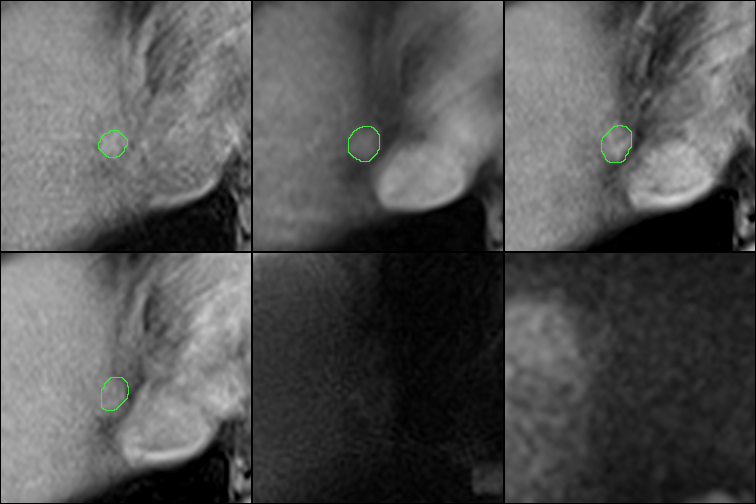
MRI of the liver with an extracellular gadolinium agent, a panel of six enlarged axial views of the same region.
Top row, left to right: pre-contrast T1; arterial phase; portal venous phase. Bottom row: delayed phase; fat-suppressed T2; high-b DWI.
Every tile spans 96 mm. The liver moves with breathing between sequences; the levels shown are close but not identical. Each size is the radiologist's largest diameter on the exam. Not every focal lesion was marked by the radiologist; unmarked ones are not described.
Reading: This image shows a 16 mm segment 8 observation. It is brighter than the liver on pre-contrast T1. It is hyperintense in the arterial phase. It is brighter than the liver in the portal venous phase. It is darker than the liver in the delayed phase (washout). It is not visible on T2. The radiologist also recorded an enhancing capsule.
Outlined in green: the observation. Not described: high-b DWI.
Summary: Observation of 16 mm in segment 8. Major LI-RADS features recorded: arterial phase hyperenhancement, washout and an enhancing capsule. LR-5, definitely HCC. Diagnosed as hepatocellular carcinoma on imaging.